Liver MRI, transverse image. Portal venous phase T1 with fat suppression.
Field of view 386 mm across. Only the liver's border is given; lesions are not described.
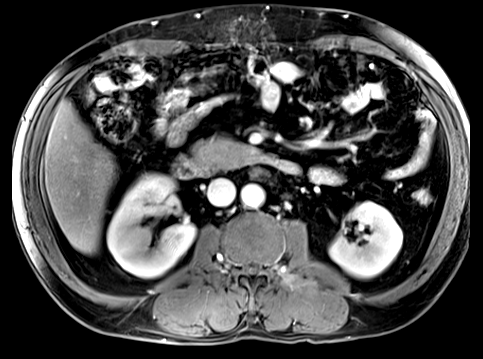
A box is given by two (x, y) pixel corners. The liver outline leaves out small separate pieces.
The liver lies within (49, 103)-(112, 251).